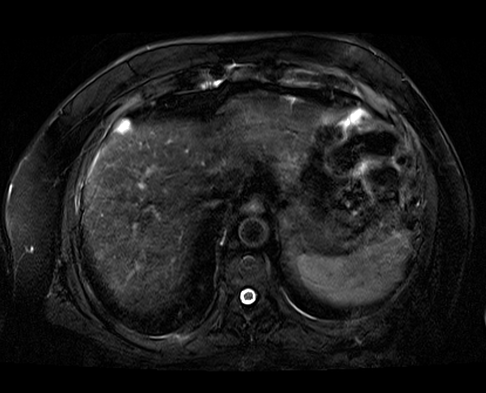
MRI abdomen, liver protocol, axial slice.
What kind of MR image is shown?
Fat-suppressed T2.
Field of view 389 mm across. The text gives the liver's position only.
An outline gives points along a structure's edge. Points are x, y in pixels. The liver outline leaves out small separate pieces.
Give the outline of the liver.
The outline of the liver runs through 247,100 268,100 294,107 306,108 314,112 313,126 305,141 302,156 298,163 295,175 291,181 282,186 279,184 271,168 259,158 252,161 244,168 239,169 232,182 228,184 215,185 207,194 208,200 213,205 197,223 189,239 187,255 184,261 186,283 181,291 172,301 155,310 144,310 125,304 117,296 101,273 92,244 88,237 85,217 83,215 89,182 107,145 113,138 120,136 130,128 144,122 194,122 208,125 223,115 235,103.